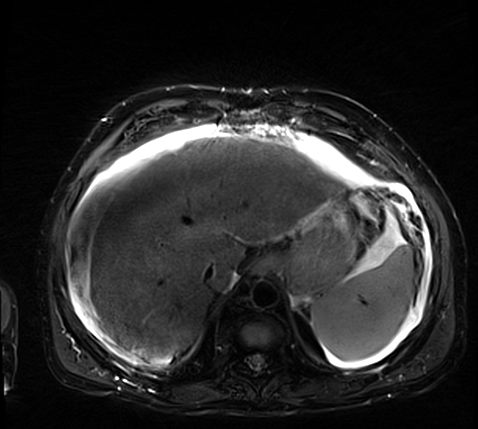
MRI abdomen, liver protocol, axial image.
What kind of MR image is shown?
Fat-suppressed T2.
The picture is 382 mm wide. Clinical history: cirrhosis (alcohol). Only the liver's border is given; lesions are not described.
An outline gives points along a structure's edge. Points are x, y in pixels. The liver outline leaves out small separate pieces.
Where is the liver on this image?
Liver outline: (206, 142) (253, 142) (255, 144) (283, 150) (317, 167) (342, 183) (342, 186) (338, 193) (320, 199) (303, 216) (290, 221) (278, 232) (259, 236) (237, 235) (233, 241) (239, 247) (240, 252) (239, 257) (236, 259) (236, 263) (230, 270) (230, 278) (228, 282) (214, 297) (203, 305) (191, 329) (181, 341) (170, 347) (156, 349) (129, 338) (115, 327) (104, 313) (96, 294) (95, 280) (92, 273) (92, 237) (98, 223) (110, 205) (129, 183) (131, 183) (146, 169) (158, 164) (160, 161) (190, 147) (204, 144).